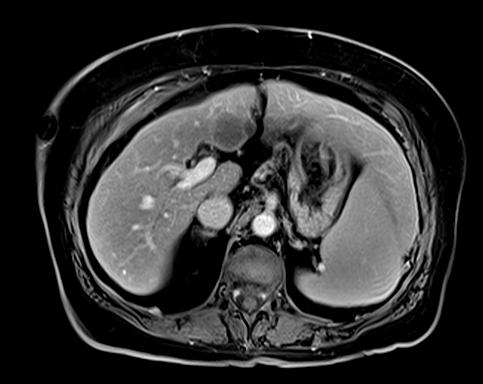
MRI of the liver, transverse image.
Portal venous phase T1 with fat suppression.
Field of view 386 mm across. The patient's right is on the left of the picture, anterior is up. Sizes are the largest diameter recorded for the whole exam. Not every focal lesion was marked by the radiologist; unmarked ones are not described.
Findings: A 44 mm observation in segment IV is seen. It washes out in the portal venous phase. The radiologist also recorded an enhancing capsule in the portal venous phase.
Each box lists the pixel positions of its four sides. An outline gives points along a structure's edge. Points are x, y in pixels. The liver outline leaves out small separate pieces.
Position of the observation: left=210, top=113, right=254, bottom=150.
Conclusion: With all sequences, the radiologist's category is LR-5 (definitely HCC). Diagnosed as hepatocellular carcinoma on imaging.
The outline of the liver runs through (239, 87) (251, 89) (254, 94) (254, 104) (249, 109) (249, 115) (254, 123) (254, 129) (251, 135) (237, 149) (218, 149) (211, 143) (200, 144) (181, 168) (175, 180) (174, 189) (176, 191) (184, 191) (202, 184) (204, 181) (211, 179) (220, 172) (226, 165) (237, 166) (240, 169) (236, 183) (230, 189) (223, 190) (221, 192) (209, 192) (205, 199) (195, 207) (183, 230) (175, 236) (172, 242) (168, 254) (168, 267) (166, 269) (165, 277) (161, 281) (145, 290) (137, 290) (114, 278) (93, 251) (89, 238) (87, 215) (89, 213) (90, 203) (99, 184) (123, 153) (142, 135) (144, 135) (150, 127) (168, 117) (205, 105) (222, 95) (227, 95). Another part of it: (267, 83) (286, 84) (302, 90) (316, 98) (330, 101) (374, 123) (393, 141) (398, 147) (407, 168) (408, 181) (413, 193) (413, 230) (411, 232) (407, 248) (403, 243) (402, 235) (400, 233) (399, 220) (384, 192) (384, 188) (380, 180) (380, 172) (377, 167) (367, 158) (353, 150) (342, 147) (325, 138) (316, 137) (310, 132) (306, 125) (291, 125) (281, 129) (267, 128) (267, 114) (268, 106) (270, 104) (270, 94) (268, 92).